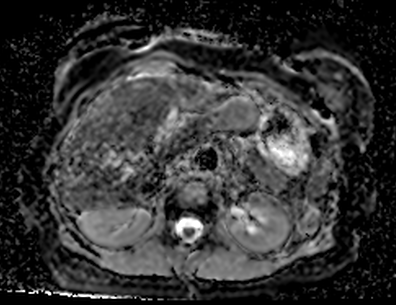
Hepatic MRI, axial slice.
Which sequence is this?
Apparent diffusion coefficient map.
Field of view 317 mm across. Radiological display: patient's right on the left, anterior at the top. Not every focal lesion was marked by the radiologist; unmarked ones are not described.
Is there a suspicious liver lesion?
Lesion of 32 mm in the liver. It is visible on the ADC map.
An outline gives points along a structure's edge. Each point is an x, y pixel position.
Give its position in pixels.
The outline of the lesion runs through (234, 98) (246, 98) (256, 106) (258, 119) (251, 128) (234, 129) (226, 126) (221, 118) (221, 111) (226, 103).
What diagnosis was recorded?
Reading of the full exam: LR-5 (definitely HCC). Tissue diagnosis: moderately differentiated HCC.